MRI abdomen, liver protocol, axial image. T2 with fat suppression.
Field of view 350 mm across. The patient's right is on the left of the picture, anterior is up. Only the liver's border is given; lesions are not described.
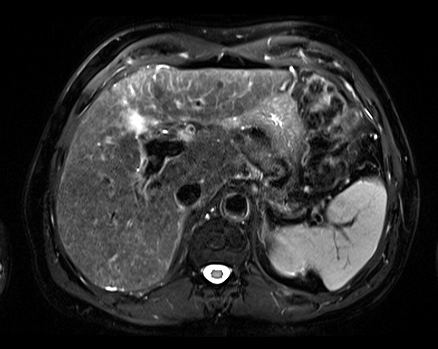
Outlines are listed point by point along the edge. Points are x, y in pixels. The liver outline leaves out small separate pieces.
The outline of the liver runs through (151, 67) (168, 68) (181, 73) (199, 70) (225, 70) (278, 72) (287, 73) (287, 75) (269, 95) (253, 108) (227, 118) (174, 117) (160, 122) (137, 111) (130, 114) (128, 125) (136, 139) (138, 157) (136, 188) (148, 200) (150, 199) (149, 188) (153, 181) (169, 162) (190, 150) (197, 131) (206, 127) (213, 127) (220, 129) (223, 133) (235, 133) (225, 143) (222, 163) (207, 185) (206, 181) (200, 178) (174, 188) (173, 196) (178, 203) (178, 216) (174, 244) (166, 261) (165, 270) (154, 281) (140, 286) (104, 287) (90, 278) (73, 262) (65, 247) (60, 222) (63, 175) (76, 133) (98, 102) (121, 82).